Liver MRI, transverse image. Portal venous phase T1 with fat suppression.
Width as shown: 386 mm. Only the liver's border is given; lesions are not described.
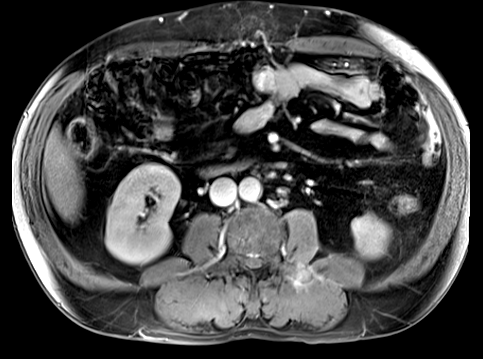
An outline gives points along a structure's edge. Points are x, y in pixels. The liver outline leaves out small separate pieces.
Liver outline: (54, 131) (56, 131) (59, 136) (60, 145) (70, 160) (81, 188) (80, 208) (74, 217) (67, 216) (63, 213) (56, 205) (53, 198) (49, 177) (47, 148).